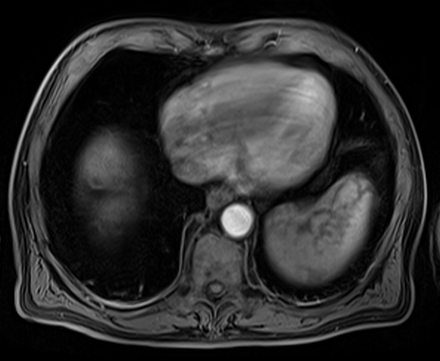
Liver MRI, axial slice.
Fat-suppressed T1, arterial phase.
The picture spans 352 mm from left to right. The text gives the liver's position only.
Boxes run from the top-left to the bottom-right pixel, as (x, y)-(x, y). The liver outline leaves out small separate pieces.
The liver lies within (80, 134)-(137, 233).